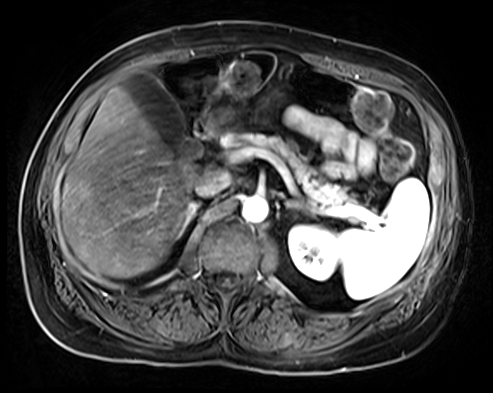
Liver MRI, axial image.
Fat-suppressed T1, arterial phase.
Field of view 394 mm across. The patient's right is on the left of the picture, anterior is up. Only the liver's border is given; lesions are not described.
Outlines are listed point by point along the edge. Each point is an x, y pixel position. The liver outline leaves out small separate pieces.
The liver's border passes through 116,90 121,91 126,96 135,107 144,123 170,148 171,161 184,158 198,164 200,167 192,180 190,190 185,193 183,214 170,238 168,248 160,260 142,270 111,274 89,267 69,244 63,223 62,198 73,167 79,159 86,141 106,102.